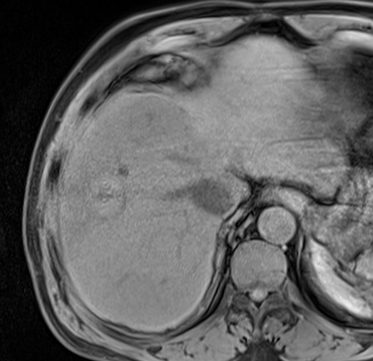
Hepatic MRI with an extracellular gadolinium agent, four matched axial images.
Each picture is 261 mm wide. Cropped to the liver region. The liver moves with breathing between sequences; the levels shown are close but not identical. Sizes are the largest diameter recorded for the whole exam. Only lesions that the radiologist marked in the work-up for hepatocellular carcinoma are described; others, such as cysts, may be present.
1. Pre-contrast T1 with fat suppression. A mass of 37 mm in segment 8 is about isointense to the liver on pre-contrast T1.
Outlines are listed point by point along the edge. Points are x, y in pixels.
The outline of the 37 mm mass in segment 8 runs through 105,174 116,177 121,185 121,204 119,211 113,213 107,218 104,218 98,213 96,204 91,198 92,182 96,178.
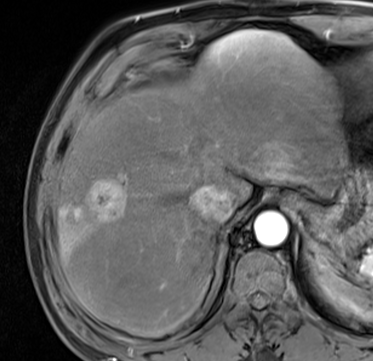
2. Fat-suppressed T1, arterial phase. The 37 mm mass in segment 8 is hyperenhancing in the arterial phase. Outline of the 37 mm mass in segment 8: 101,179 115,181 124,192 125,201 123,215 119,219 100,218 85,202 84,197 89,192 91,184 94,181.
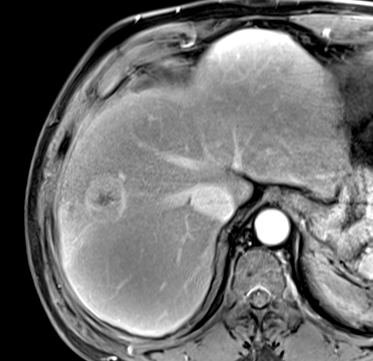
3. Portal venous phase T1 with fat suppression. The 37 mm mass in segment 8 is about isointense to the liver in the portal venous phase and is bordered by an enhancing capsule. The outline of the 37 mm mass in segment 8 runs through 100,175 109,175 118,181 123,194 123,214 118,221 98,221 91,219 89,216 85,203 86,191 93,179.
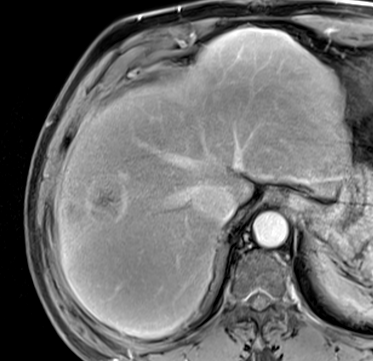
4. T1 fat-sat after contrast, delayed phase. The 37 mm mass in segment 8 shows washout in the delayed phase and has an enhancing capsule. Outline of the 37 mm mass in segment 8: 108,177 119,180 123,188 125,208 124,212 116,222 101,224 92,218 87,208 87,200 93,183.
{"impression": "37 mm segment 8 mass. LI-RADS category LR-5 (definitely HCC). Biopsy: moderately differentiated hepatocellular carcinoma. Another marked finding is a nodule of 21 mm in segment 8 (LR-5, HCC by imaging)."}